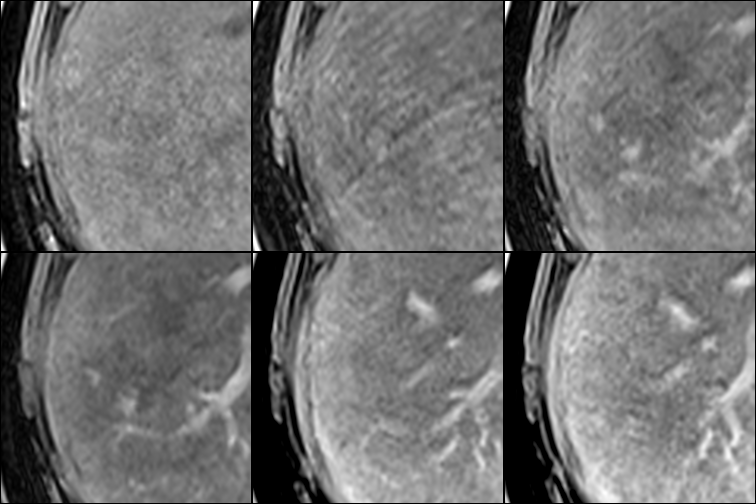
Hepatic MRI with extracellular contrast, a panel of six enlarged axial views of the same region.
Tiles from left to right. Upper row: pre-contrast T1; first of three arterial acquisitions; second of three arterial acquisitions. Lower row: arterial phase, third of three in one breath-hold; portal venous phase; delayed phase.
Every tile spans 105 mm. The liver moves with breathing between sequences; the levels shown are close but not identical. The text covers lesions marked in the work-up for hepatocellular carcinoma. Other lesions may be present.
A 12 mm segment 7 lesion is seen. It enhances more than the liver in the arterial phase. It is not visible on pre-contrast T1, in the portal venous phase or in the delayed phase. It is small, is seen only after contrast and enhances in the arterial phase without washout, which fits nodule-like arterial phase hyperenhancement (NAPH). LR-3 (intermediate probability of malignancy). Recorded as a presumed dysplastic nodule; not diagnosed as HCC.